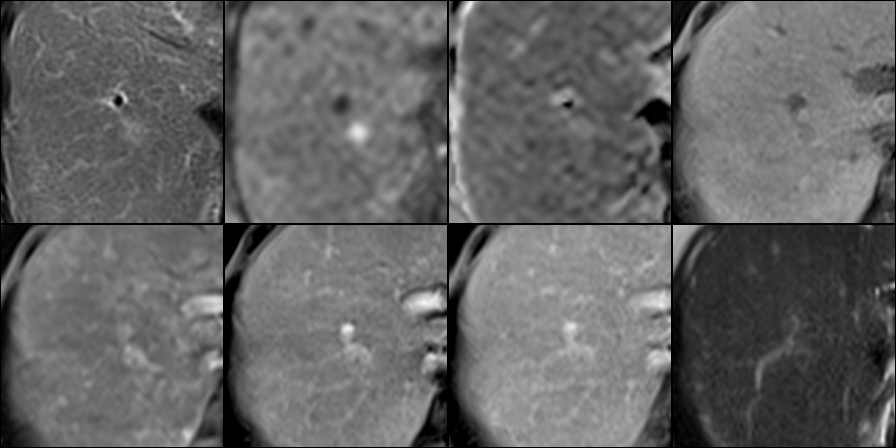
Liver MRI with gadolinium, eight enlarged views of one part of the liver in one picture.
Tiles from left to right. Upper row: fat-suppressed T2; high-b DWI; ADC map; pre-contrast T1. Lower row: arterial phase; portal venous phase; delayed phase; T2 HASTE.
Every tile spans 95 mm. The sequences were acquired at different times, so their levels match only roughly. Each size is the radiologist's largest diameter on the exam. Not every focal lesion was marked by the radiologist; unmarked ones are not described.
A lesion of 1.6 cm in segment VIII is seen. It is mildly hyperintense on T2. It has high signal on high b-value diffusion. It is bright on the ADC map. It is hypointense on pre-contrast T1. It shows arterial phase hyperenhancement. It stays brighter than the liver in the portal venous phase (no washout). It shows no washout in the delayed phase and has an enhancing capsule. It is bright on both diffusion and the ADC map, so it does not restrict diffusion. These views pass off its widest part.
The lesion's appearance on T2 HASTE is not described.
Recorded diagnosis: HCC.